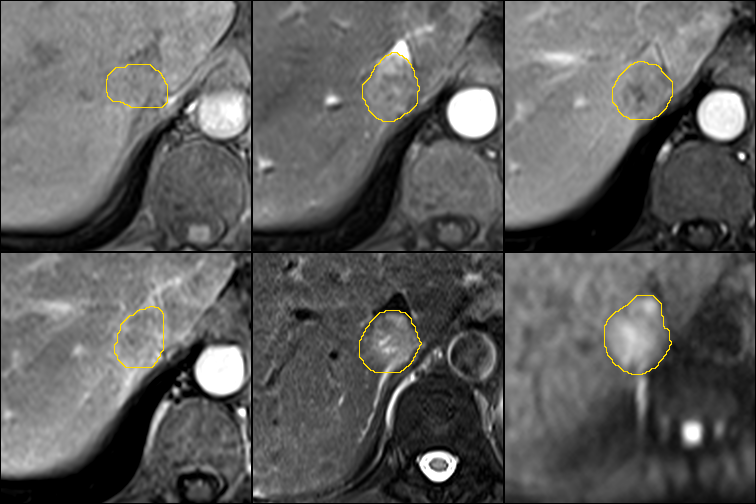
MRI of the liver with extracellular contrast, six enlarged views of one part of the liver in one picture.
Top row, left to right: pre-contrast T1; arterial phase; portal venous phase. Bottom row: delayed phase; fat-suppressed T2; high-b DWI.
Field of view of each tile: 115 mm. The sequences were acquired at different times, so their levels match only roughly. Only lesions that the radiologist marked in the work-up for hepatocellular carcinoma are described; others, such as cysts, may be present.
- Findings: There is a 32 mm segment 7 lesion. It has nearly the same signal as the liver on pre-contrast T1. It shows arterial phase hyperenhancement. It washes out in the portal venous phase. It has nearly the same signal as the liver in the delayed phase and has an enhancing capsule. It is hyperintense on T2. It is hyperintense on high b-value diffusion.
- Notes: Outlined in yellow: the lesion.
- Impression: 32 mm segment 7 lesion. Major features: arterial phase hyperenhancement, washout and an enhancing capsule. LI-RADS LR-5. Biopsy showed moderately differentiated hepatocellular carcinoma.